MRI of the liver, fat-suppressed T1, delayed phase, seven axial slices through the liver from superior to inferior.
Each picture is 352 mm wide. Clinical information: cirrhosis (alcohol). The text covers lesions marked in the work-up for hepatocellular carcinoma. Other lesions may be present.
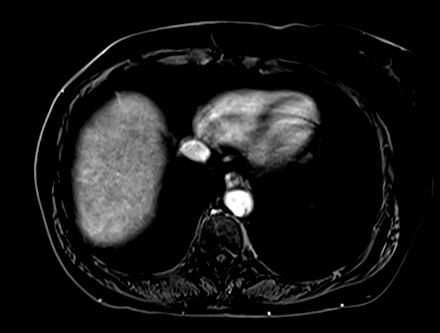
(1/7) A 14 mm segment 7 observation has nearly the same signal as the liver in the delayed phase and is bordered by an enhancing capsule.
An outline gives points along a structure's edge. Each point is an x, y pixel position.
The outline of the 14 mm observation in segment 7 runs through (91, 170) (95, 170) (97, 174) (91, 182) (87, 183) (83, 180) (83, 175).
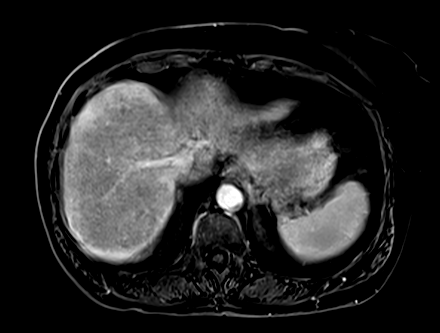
(2/7)
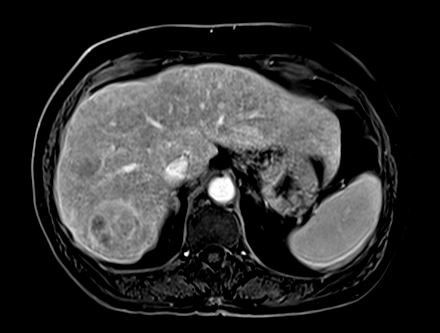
(3/7) A 30 mm observation in segment 7 shows washout in the delayed phase. Outline of the 30 mm observation in segment 7: (95, 216) (102, 216) (110, 222) (110, 228) (113, 234) (113, 244) (108, 249) (103, 249) (92, 236) (92, 221).
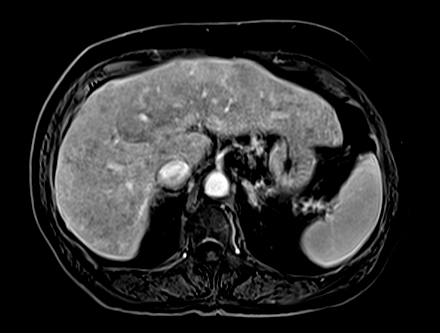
(4/7)
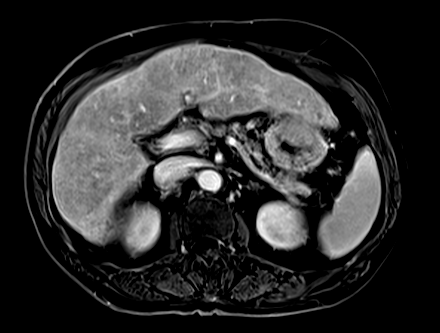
(5/7)
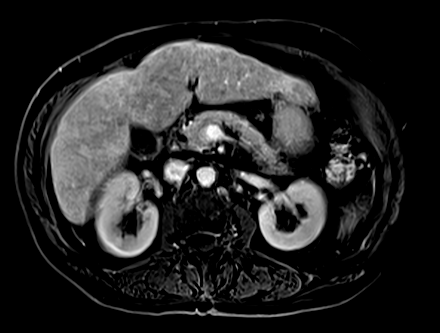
(6/7)
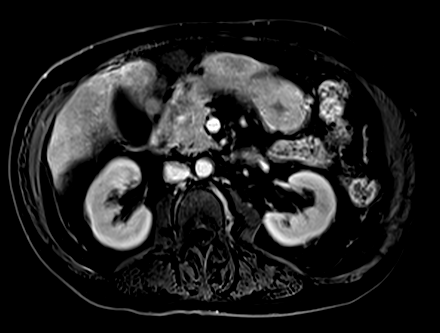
(7/7)
Impression: Marked on the whole exam (two): 30 mm observation in segment 7, LR-5, HCC by imaging; 14 mm observation in segment 7, LR-5, HCC by imaging. Recorded pattern: multiple tumors; Barcelona criteria: early stage. The radiologist recorded moderate cirrhotic distortion.